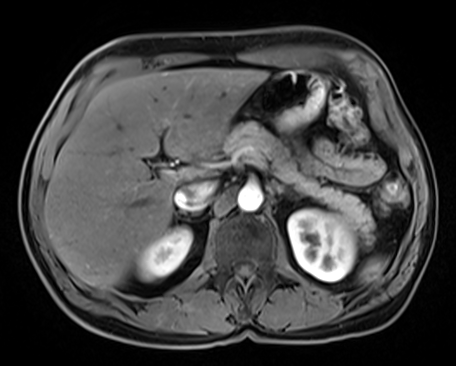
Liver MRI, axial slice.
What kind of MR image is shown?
T1 fat-sat after contrast, arterial phase.
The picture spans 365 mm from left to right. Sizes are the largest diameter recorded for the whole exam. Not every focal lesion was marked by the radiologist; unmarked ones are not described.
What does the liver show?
No HCC was found on this exam. Chronic liver disease without cirrhosis.
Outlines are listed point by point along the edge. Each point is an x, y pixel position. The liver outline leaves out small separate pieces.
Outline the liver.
The liver's border passes through (189, 70) (253, 71) (267, 73) (267, 76) (257, 82) (244, 96) (240, 105) (229, 117) (228, 128) (220, 137) (220, 150) (209, 157) (192, 155) (186, 159) (172, 158) (166, 152) (165, 147) (166, 138) (172, 128) (167, 124) (159, 130) (156, 136) (155, 150) (143, 155) (140, 160) (150, 182) (161, 181) (163, 172) (176, 174) (176, 184) (169, 195) (168, 226) (143, 249) (132, 271) (127, 274) (123, 283) (91, 281) (78, 273) (62, 255) (51, 235) (49, 198) (58, 156) (64, 146) (75, 135) (95, 101) (107, 88) (117, 83) (144, 76) (178, 74).